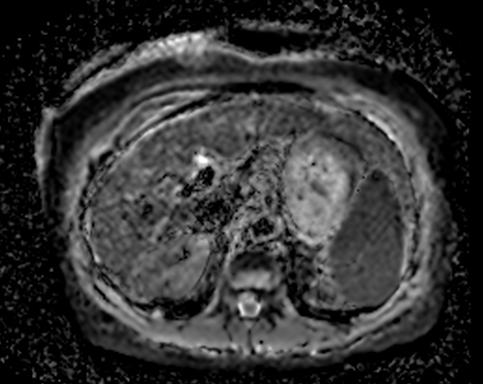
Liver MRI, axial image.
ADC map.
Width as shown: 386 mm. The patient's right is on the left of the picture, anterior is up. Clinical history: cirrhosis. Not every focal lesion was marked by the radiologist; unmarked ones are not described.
A lesion of 44 mm in segment IV is seen. It is dark on the ADC map. On the whole exam it was read as LI-RADS LR-5. HCC by imaging criteria.